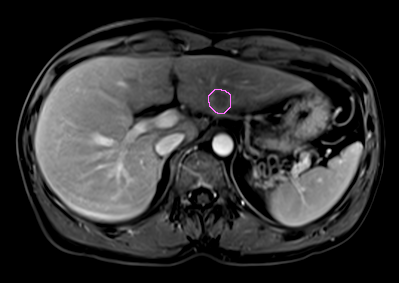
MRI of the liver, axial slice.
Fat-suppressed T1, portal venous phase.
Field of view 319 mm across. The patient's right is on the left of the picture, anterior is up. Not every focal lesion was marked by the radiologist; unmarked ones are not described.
- Findings: 18 mm segment III lesion. It washes out in the portal venous phase. The radiologist also recorded an enhancing capsule in the portal venous phase.
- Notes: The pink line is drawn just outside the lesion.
- Impression: On the whole exam it was read as LR-5 (definitely HCC). Biopsy: moderately differentiated hepatocellular carcinoma.